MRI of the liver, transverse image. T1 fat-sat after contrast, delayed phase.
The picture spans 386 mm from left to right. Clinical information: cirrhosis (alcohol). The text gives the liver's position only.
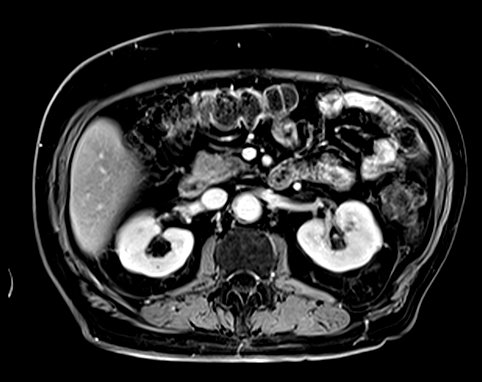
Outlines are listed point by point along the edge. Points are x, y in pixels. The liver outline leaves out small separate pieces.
The liver's border passes through 94,116 107,116 118,126 120,129 121,144 124,152 131,163 142,172 140,190 127,209 124,210 113,223 104,244 104,254 102,259 99,260 93,259 86,253 74,234 74,229 71,223 71,209 69,207 69,163 72,157 72,149 77,138.